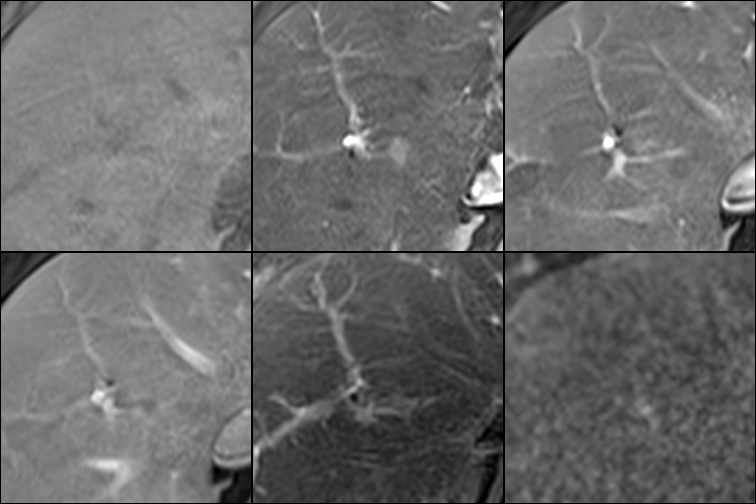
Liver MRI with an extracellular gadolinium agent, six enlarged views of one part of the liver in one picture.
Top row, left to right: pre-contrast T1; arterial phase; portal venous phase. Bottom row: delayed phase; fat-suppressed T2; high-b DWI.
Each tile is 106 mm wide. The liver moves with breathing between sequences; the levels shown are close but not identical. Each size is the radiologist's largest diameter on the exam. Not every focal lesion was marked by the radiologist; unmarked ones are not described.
A 13 mm segment 8 lesion is seen. It is about isointense to the liver on pre-contrast T1. It enhances more than the liver in the arterial phase. It is about isointense to the liver in the portal venous phase and has an enhancing capsule. It washes out in the delayed phase. It is slightly brighter than the liver on T2. It is not visible on high b-value diffusion. It is cut away from its widest part on these views.
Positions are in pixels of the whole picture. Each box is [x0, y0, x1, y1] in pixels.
Position of the lesion on the pre-contrast T1 tile: [139, 144, 152, 159]. On the arterial phase tile, the lesion lies within [390, 139, 406, 166]. Also recorded: fat in the lesion. LI-RADS category LR-5 (definitely HCC). Diagnosed as hepatocellular carcinoma on imaging.